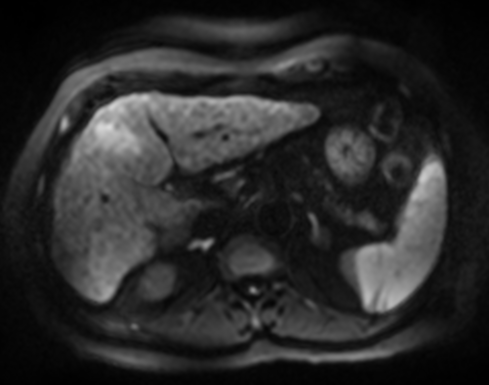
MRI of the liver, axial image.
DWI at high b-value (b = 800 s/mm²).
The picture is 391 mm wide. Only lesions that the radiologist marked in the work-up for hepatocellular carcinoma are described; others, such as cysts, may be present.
Reading: 45 mm segment 4 observation. It has high signal on high b-value diffusion.
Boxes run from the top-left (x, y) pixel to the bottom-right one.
Bounding box of the observation: (95, 123) to (139, 154).